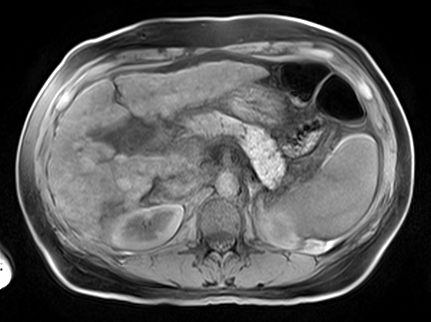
MRI abdomen, liver protocol, transverse image.
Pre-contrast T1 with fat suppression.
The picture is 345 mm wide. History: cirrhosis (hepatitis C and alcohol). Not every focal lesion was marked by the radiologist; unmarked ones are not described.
Findings: A 16 mm segment V nodule is seen. It is mildly hyperintense on pre-contrast T1.
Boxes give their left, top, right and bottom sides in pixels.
The nodule lies within left=80, top=159, right=93, bottom=171.
IMPRESSION: Reading of the full exam: LI-RADS category LR-3 (intermediate probability of malignancy). Recorded as a presumed dysplastic nodule; not diagnosed as HCC.